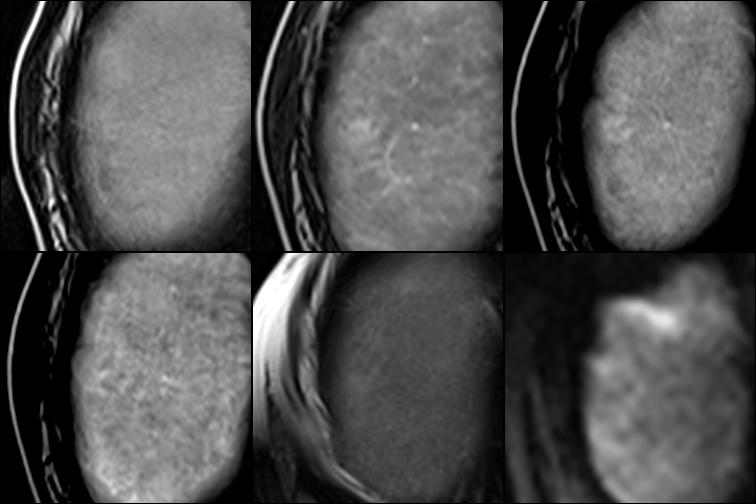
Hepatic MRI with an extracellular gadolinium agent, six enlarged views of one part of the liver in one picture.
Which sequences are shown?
Top row, left to right: pre-contrast T1; arterial phase; portal venous phase. Bottom row: delayed phase; fat-suppressed T2; high-b DWI.
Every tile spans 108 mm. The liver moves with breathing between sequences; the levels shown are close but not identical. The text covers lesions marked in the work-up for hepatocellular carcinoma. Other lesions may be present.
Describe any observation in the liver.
A 14 mm segment VII nodule is seen. It is hyperenhancing in the arterial phase. It has nearly the same signal as the liver in the portal venous phase and is bordered by an enhancing capsule. It is partly darker than the liver in the delayed phase (subtle washout). It is mildly hyperintense on T2. It cannot be told from the liver on high b-value diffusion.
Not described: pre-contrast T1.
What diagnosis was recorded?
14 mm segment VII nodule. LI-RADS LR-5. HCC by imaging criteria.